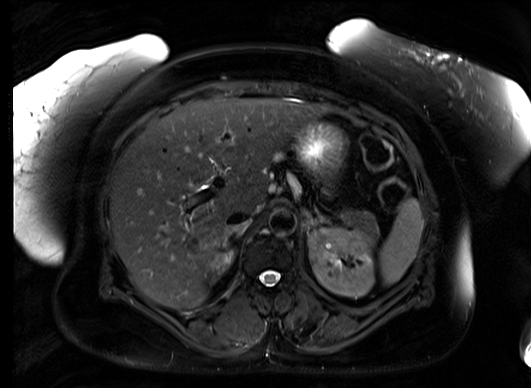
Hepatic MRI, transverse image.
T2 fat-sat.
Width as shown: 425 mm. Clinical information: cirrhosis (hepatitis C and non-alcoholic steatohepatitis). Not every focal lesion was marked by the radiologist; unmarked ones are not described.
Description: There is an observation of 30 mm in segment 7. It is mildly hyperintense on T2.
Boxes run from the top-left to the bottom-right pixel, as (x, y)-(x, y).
The observation lies within (189, 230)-(218, 257).
Conclusion: On the whole exam it was read as LR-5, definitely HCC. Biopsy: well differentiated hepatocellular carcinoma.